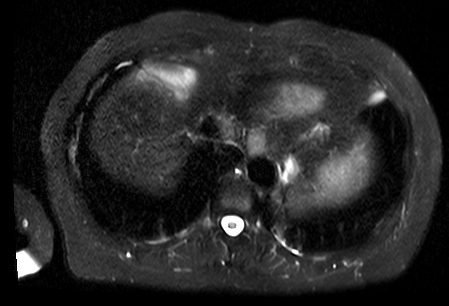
Hepatic MRI, fat-suppressed T2, seven axial slices through the liver from superior to inferior.
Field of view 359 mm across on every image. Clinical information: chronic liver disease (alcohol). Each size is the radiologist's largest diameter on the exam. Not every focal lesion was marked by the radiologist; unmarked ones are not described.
Image 1
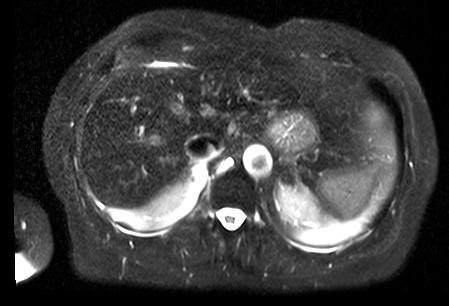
Image 2
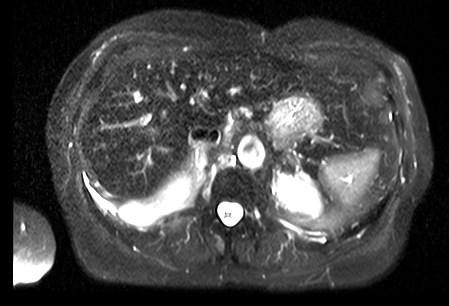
Image 3
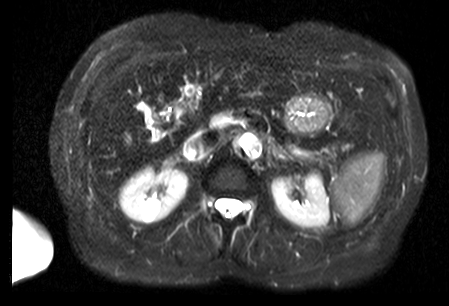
Image 4
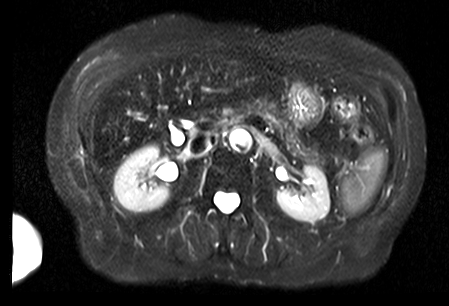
Image 5
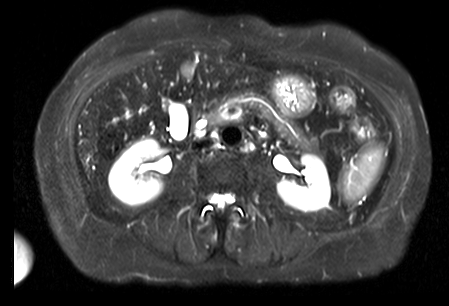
Image 6: A 14 mm observation in segment 4 is brighter than the liver on T2.
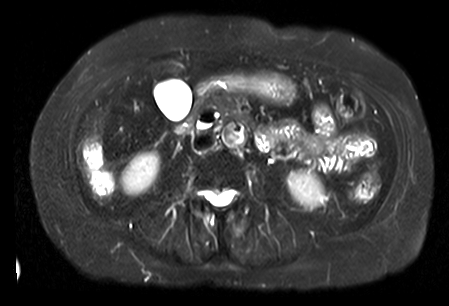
Image 7
Conclusion: Marked on the whole exam (one): 14 mm segment 4 observation, LR-5, biopsy-proven HCC. Single tumor, very early stage by the Barcelona criteria. The radiologist recorded no cirrhotic distortion.